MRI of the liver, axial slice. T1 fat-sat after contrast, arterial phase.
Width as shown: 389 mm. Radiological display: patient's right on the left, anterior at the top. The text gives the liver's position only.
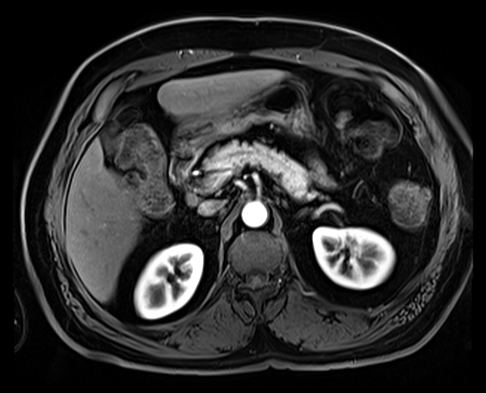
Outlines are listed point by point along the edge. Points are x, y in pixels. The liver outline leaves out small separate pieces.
The outline of the liver runs through 98,141 98,146 101,151 101,163 125,196 131,216 138,221 137,230 131,243 120,256 116,264 113,282 105,300 102,300 98,294 92,291 81,276 72,260 71,242 69,240 69,219 71,217 72,198 74,196 75,187 86,157. A separate part of the liver in this plane: 258,74 280,75 257,88 251,89 245,94 239,95 235,98 230,98 212,106 202,107 191,112 165,109 160,103 160,90 171,84 196,84 221,78 249,77.